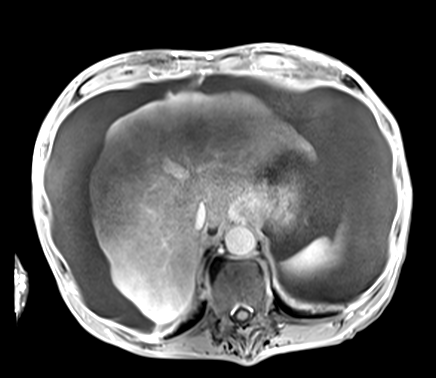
Liver MRI, axial image.
Fat-suppressed T1, delayed phase.
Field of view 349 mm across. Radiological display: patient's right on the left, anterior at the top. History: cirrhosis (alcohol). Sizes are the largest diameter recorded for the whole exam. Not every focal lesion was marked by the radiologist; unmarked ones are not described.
This patient had no HCC.